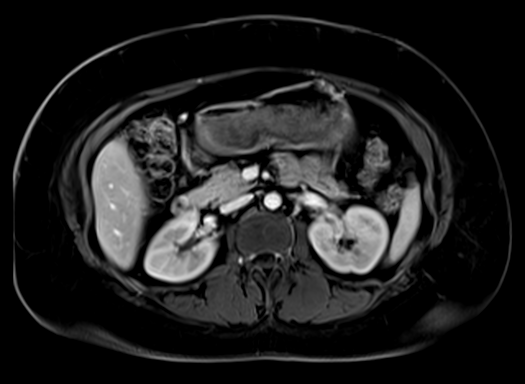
Liver MRI, axial image.
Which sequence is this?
Portal venous phase T1 with fat suppression.
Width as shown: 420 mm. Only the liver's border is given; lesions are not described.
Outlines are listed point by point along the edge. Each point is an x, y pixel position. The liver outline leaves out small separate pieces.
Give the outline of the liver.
The outline of the liver runs through (120, 138) (125, 138) (130, 156) (137, 166) (137, 170) (140, 174) (143, 189) (142, 243) (140, 245) (140, 252) (135, 265) (128, 268) (112, 263) (103, 251) (100, 238) (97, 234) (97, 227) (94, 221) (94, 209) (92, 206) (92, 172) (95, 161) (108, 144).